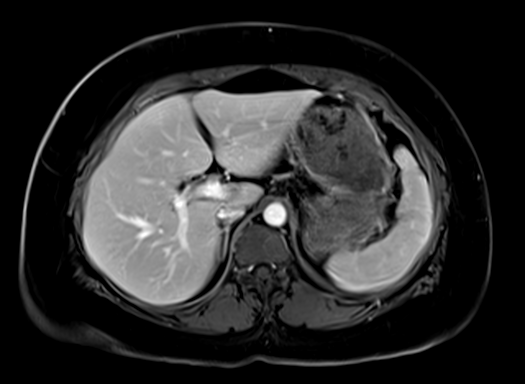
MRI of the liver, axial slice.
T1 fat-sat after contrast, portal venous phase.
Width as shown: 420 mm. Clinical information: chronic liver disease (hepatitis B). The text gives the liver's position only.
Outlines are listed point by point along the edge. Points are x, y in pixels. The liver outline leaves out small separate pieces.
Liver outline: 309,87 317,87 316,99 301,113 283,143 283,146 275,154 266,170 260,176 245,175 243,173 229,175 220,170 217,171 222,176 227,177 228,179 240,181 243,184 260,184 263,187 263,202 259,206 250,207 235,214 225,226 220,249 217,253 214,268 212,270 212,281 206,290 195,298 189,299 185,303 153,304 134,298 116,285 108,276 97,258 84,245 84,210 89,197 90,179 95,173 98,165 105,160 107,154 133,117 163,98 179,97 184,94 192,95 199,90 209,89 216,94 247,94 250,92 299,92.